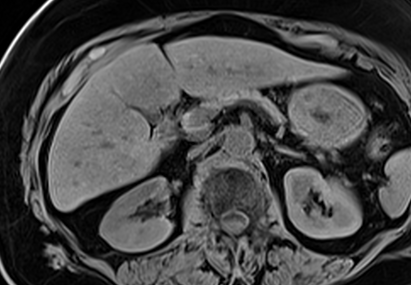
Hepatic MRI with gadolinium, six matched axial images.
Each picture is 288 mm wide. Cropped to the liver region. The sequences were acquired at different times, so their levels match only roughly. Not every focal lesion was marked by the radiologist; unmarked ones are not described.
(1/6) Unenhanced T1 fat-sat.
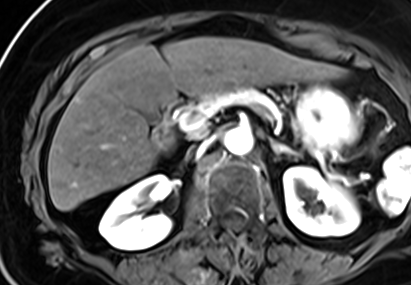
(2/6) First of three arterial acquisitions.
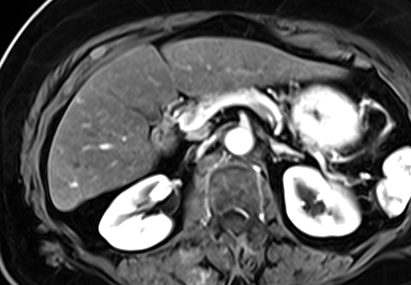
(3/6) Arterial phase, second of three in one breath-hold.
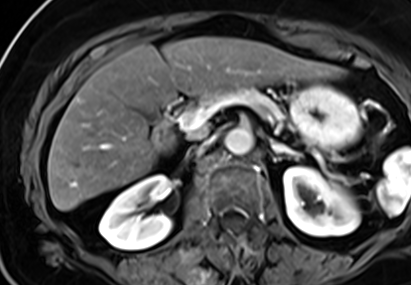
(4/6) Arterial phase, third of three in one breath-hold.
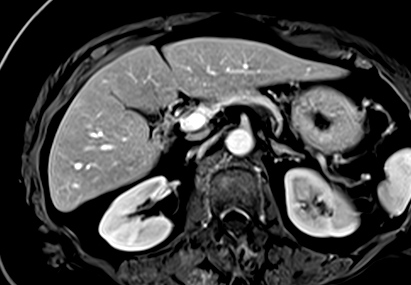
(5/6) Portal venous phase T1 with fat suppression.
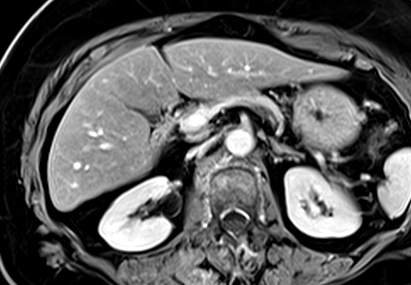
(6/6) Fat-suppressed T1, delayed phase.
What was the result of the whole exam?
This patient had no HCC. No cirrhosis was recorded.